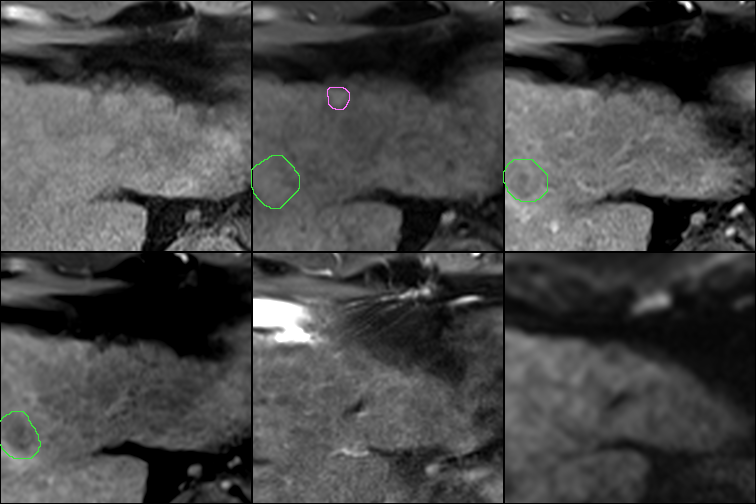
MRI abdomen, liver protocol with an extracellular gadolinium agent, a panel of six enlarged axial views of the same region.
Tiles from left to right. Upper row: pre-contrast T1; arterial phase; portal venous phase. Lower row: delayed phase; fat-suppressed T2; high-b DWI.
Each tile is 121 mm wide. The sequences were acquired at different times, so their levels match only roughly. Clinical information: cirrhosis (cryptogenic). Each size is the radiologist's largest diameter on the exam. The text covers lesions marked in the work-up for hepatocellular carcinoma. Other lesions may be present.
There is a 10 mm nodule in segment II. It is hyperenhancing in the arterial phase. It cannot be told from the liver on pre-contrast T1, in the portal venous phase, in the delayed phase or on T2. It is small, is seen only after contrast and enhances in the arterial phase without washout, which fits nodule-like arterial phase hyperenhancement (NAPH).
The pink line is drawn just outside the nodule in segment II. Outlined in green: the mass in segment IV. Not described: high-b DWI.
LI-RADS category LR-3 (intermediate probability of malignancy). The radiologist's working diagnosis was a dysplastic nodule. Another marked finding is a 31 mm segment IV mass (LR-5, HCC by imaging).